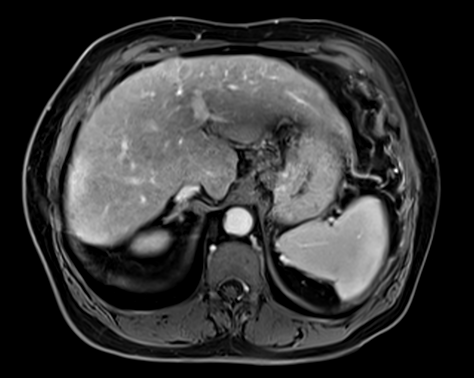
Liver MRI, transverse image.
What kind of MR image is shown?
Fat-suppressed T1, portal venous phase.
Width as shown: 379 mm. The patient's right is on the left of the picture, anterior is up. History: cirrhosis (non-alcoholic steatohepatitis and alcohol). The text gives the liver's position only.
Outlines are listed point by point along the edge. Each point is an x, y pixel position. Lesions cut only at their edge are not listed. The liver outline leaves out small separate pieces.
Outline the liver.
The outline of the liver runs through 232,61 264,64 297,74 318,92 327,106 337,117 346,135 315,122 296,120 287,112 280,113 266,120 258,128 255,134 250,137 239,137 237,135 227,134 210,123 203,123 197,128 197,132 203,138 214,141 227,148 232,154 233,168 224,181 220,193 212,192 198,178 180,181 159,209 132,232 107,242 95,241 80,235 74,229 68,212 69,175 74,166 74,153 78,138 83,129 105,104 105,102 114,93 134,81 164,67.